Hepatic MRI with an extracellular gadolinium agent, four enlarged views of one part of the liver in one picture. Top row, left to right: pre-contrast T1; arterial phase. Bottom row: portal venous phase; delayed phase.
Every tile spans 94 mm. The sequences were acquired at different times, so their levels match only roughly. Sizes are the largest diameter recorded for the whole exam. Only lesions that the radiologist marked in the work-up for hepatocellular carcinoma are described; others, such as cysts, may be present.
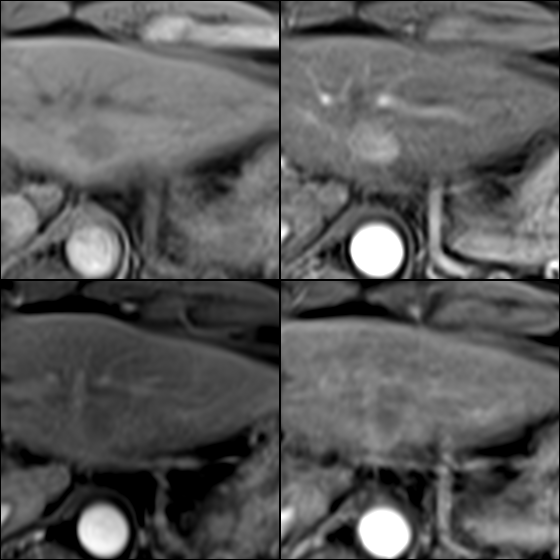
{"findings": "There is a lesion of 18 mm in segment 3. It is darker than the liver on pre-contrast T1. It enhances more than the liver in the arterial phase. It is darker than the liver in the portal venous phase (washout). It is darker than the liver in the delayed phase (washout). An enhancing capsule was recorded for this lesion.", "impression": "18 mm segment 3 lesion. Major features: arterial phase hyperenhancement, washout and an enhancing capsule. LI-RADS category LR-5 (definitely HCC). Biopsy: moderately differentiated hepatocellular carcinoma."}